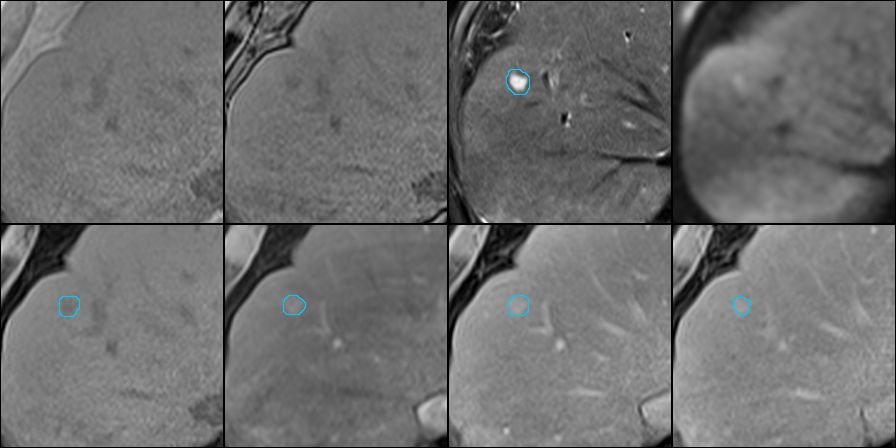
MRI of the liver with an extracellular gadolinium agent, eight enlarged views of one part of the liver in one picture.
Top row, left to right: in-phase T1; opposed-phase T1; fat-suppressed T2; high-b DWI. Bottom row: pre-contrast T1; arterial phase; portal venous phase; delayed phase.
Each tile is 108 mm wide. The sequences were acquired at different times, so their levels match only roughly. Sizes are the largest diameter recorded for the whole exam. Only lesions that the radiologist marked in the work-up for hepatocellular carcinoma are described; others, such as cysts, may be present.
There is a nodule of 1.2 cm in segment 8. It has high signal on T2. It is darker than the liver on pre-contrast T1. It is brighter than the liver in the arterial phase. It shows no washout in the portal venous phase and has no enhancing capsule. It shows no washout in the delayed phase. It is not visible on high b-value diffusion.
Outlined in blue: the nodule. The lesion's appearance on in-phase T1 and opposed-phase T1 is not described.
LR-2, probably benign. Recorded as a hemangioma.